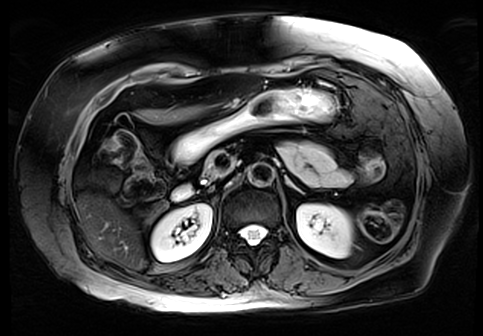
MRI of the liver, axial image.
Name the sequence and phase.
Fat-suppressed T2.
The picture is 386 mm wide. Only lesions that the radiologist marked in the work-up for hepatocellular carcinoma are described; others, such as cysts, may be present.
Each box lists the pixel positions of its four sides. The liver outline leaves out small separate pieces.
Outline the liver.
Bounding box of the liver: left=78, top=195, right=144, bottom=268. Another part of it: left=138, top=106, right=202, bottom=120.